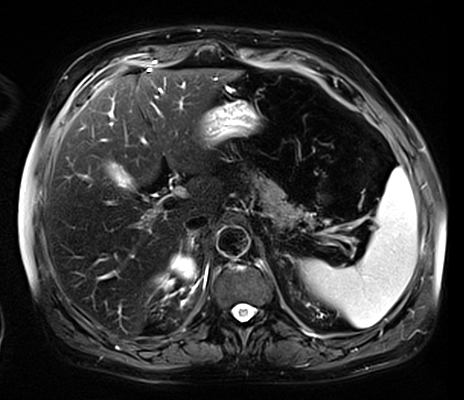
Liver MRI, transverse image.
Fat-suppressed T2.
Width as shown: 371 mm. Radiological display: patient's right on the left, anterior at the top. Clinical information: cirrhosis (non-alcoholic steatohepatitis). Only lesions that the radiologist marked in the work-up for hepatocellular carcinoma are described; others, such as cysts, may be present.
This patient had no HCC.